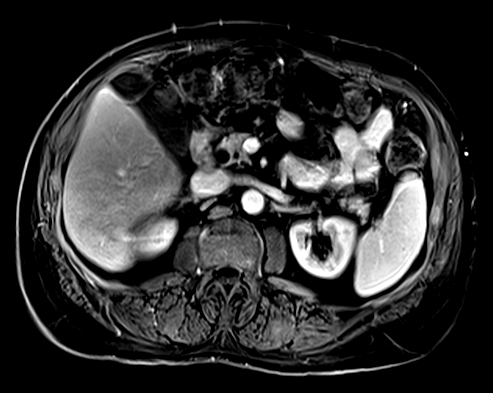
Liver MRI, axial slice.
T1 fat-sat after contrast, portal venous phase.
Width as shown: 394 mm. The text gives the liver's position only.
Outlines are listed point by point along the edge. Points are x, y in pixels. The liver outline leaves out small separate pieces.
The liver's border passes through (105, 91) (112, 94) (119, 102) (137, 115) (145, 129) (153, 136) (154, 140) (160, 147) (162, 154) (179, 169) (179, 179) (170, 199) (160, 206) (142, 213) (131, 222) (128, 232) (128, 240) (131, 246) (131, 263) (124, 268) (108, 265) (86, 253) (75, 241) (66, 215) (66, 183) (68, 181) (69, 170) (77, 154) (80, 141) (88, 127) (99, 96).